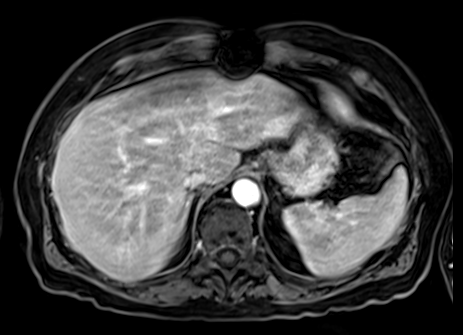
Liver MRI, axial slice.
Fat-suppressed T1, portal venous phase.
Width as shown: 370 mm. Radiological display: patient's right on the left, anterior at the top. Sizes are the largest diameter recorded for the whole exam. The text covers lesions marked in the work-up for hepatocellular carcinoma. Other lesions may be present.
This image shows a nodule in segments 2 and 4. It is brighter than the liver in the portal venous phase. The radiologist also recorded an enhancing capsule in the portal venous phase. Washout in the portal venous phase was recorded for this lesion but is not obvious on this image.
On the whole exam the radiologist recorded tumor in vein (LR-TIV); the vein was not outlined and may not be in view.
Biopsy: well differentiated hepatocellular carcinoma.